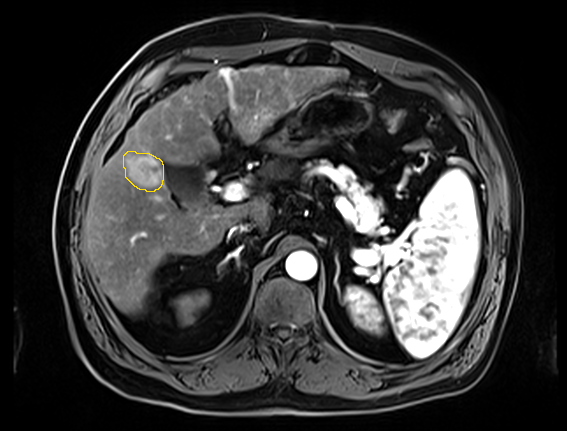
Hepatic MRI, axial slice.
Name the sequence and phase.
T1 fat-sat after contrast, arterial phase.
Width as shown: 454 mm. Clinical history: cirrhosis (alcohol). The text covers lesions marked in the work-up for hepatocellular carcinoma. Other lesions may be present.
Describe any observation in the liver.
An observation of 48 mm in segment V is seen. It shows arterial phase hyperenhancement. This slice passes off its center.
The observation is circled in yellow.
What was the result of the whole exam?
With all sequences, the radiologist's category is LR-5 (definitely HCC). Tissue diagnosis: well differentiated HCC.